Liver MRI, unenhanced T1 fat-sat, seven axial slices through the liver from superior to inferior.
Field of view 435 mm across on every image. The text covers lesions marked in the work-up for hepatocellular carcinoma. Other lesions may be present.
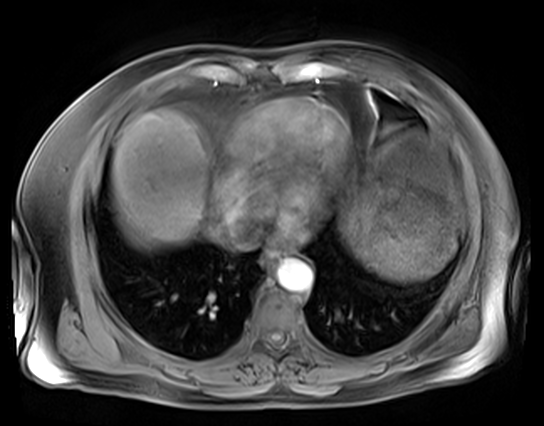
Image 1
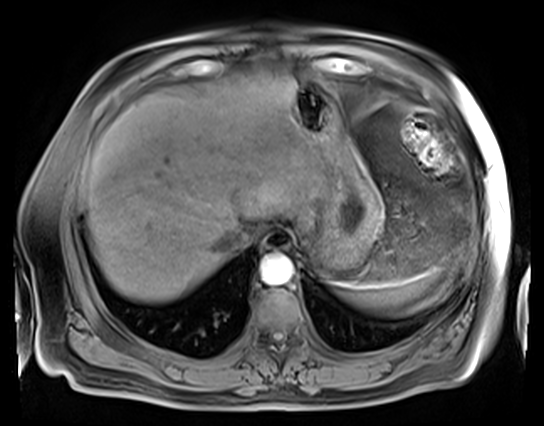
Image 2
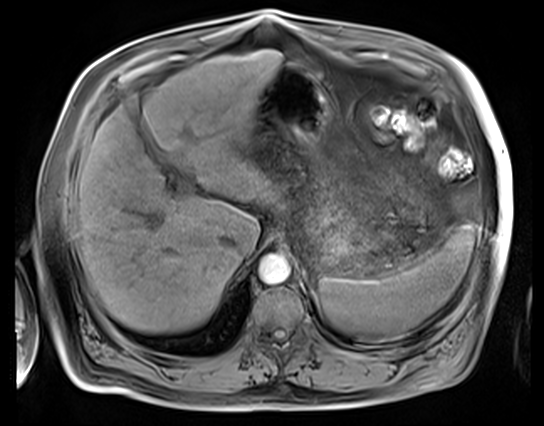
Image 3
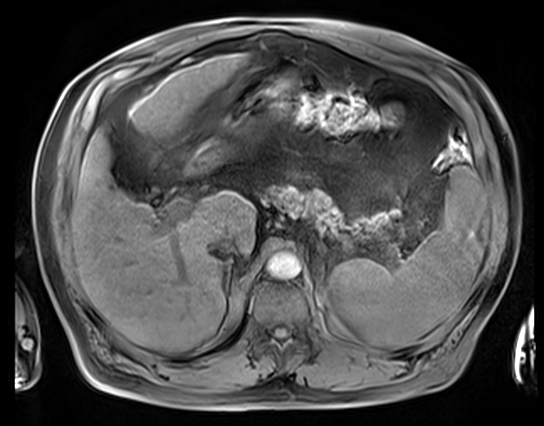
Image 4
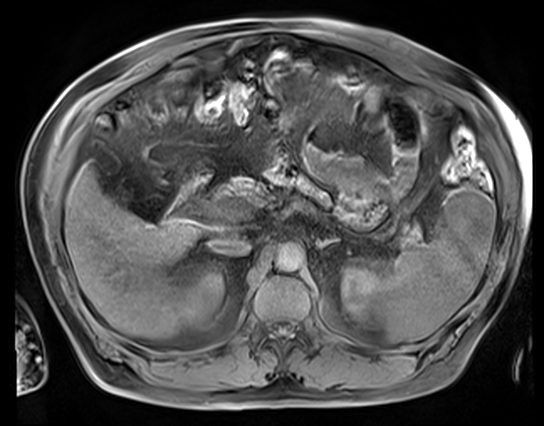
Image 5
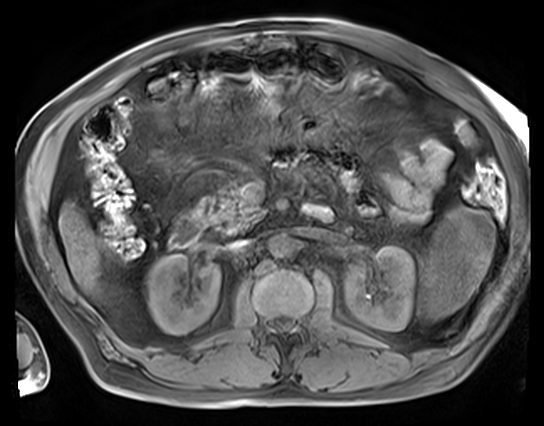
Image 6
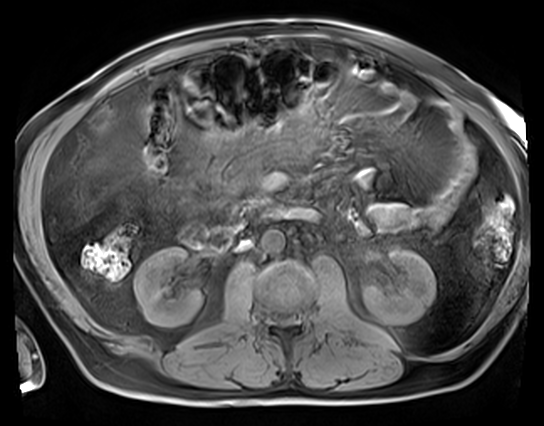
Image 7
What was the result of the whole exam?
No HCC was found on this exam. The liver is cirrhotic.